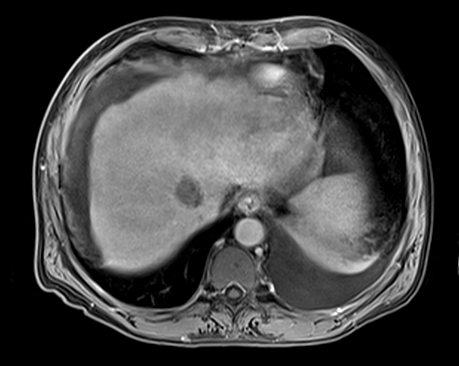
Hepatic MRI, axial image.
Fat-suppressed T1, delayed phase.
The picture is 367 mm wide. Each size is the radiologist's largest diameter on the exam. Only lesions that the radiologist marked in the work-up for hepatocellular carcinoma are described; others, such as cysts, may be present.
28 mm nodule in segment 8. It is darker than the liver in the delayed phase. The radiologist also recorded an enhancing capsule in the delayed phase.